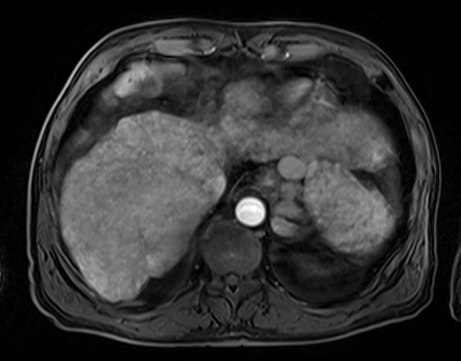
MRI abdomen, liver protocol, transverse image.
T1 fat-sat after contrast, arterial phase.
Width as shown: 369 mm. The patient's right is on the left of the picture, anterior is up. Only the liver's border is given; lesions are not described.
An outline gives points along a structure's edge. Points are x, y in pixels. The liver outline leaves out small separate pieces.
The outline of the liver runs through 239,101 249,101 265,118 283,123 299,121 318,113 351,112 369,116 383,132 394,155 378,167 355,166 344,159 329,158 319,154 307,157 284,154 264,160 234,153 226,158 222,167 208,176 206,187 212,193 212,198 183,246 162,270 144,277 134,292 124,297 109,296 95,287 88,280 61,231 60,203 68,173 73,164 88,156 98,144 113,133 124,121 136,116 159,112 180,120 204,119 224,106.